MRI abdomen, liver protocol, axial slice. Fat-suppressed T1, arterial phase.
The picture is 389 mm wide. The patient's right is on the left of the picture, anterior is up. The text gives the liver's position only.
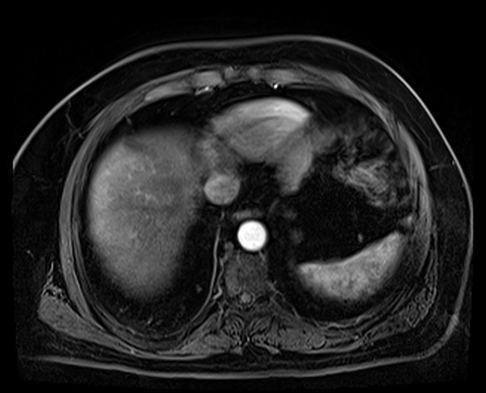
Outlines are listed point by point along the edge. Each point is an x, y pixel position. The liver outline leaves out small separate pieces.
The liver's border passes through 166,135 181,135 183,139 184,151 192,175 192,197 190,200 189,210 181,229 180,239 168,270 156,285 151,287 140,287 129,281 118,271 105,250 95,222 95,190 102,169 108,157 114,151 126,145 148,141 150,139.